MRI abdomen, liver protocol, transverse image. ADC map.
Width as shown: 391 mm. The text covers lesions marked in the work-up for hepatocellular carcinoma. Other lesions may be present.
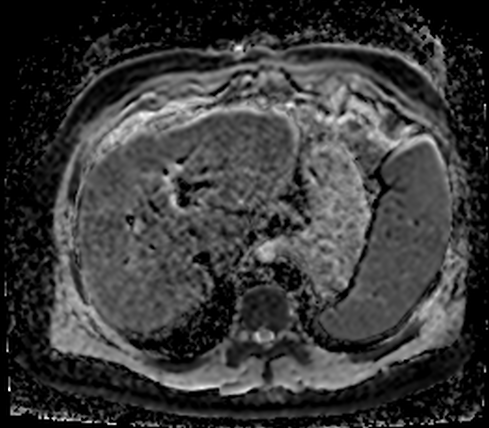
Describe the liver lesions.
No hepatocellular carcinoma was diagnosed in this patient. Background: cirrhosis.